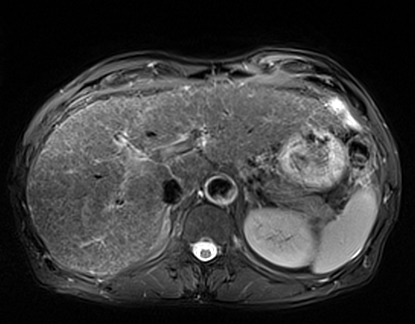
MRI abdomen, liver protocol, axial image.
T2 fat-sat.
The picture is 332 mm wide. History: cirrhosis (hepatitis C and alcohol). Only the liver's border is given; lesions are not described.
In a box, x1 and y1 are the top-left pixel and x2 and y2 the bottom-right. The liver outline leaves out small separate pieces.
Bounding box of the liver: x1=30 y1=86 x2=345 y2=268.